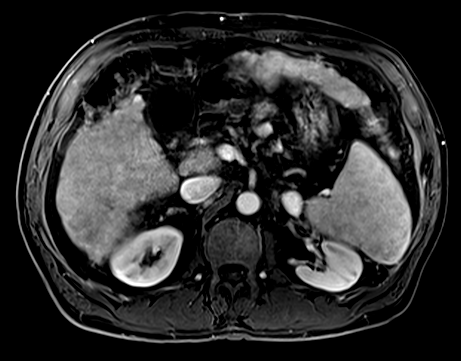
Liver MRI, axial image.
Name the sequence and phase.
T1 fat-sat after contrast, portal venous phase.
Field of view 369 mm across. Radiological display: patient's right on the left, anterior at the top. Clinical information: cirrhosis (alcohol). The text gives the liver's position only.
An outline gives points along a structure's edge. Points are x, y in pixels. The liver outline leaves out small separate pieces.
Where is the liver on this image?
The outline of the liver runs through (133, 96) (137, 96) (140, 99) (138, 117) (147, 130) (149, 137) (157, 145) (159, 153) (177, 178) (177, 186) (168, 191) (153, 191) (144, 196) (129, 211) (131, 231) (128, 237) (117, 243) (101, 261) (98, 261) (95, 260) (89, 252) (72, 237) (64, 223) (58, 202) (59, 179) (71, 141) (79, 133) (104, 121) (121, 102). Another part of it: (244, 51) (260, 57) (271, 51) (281, 56) (291, 57) (293, 59) (322, 66) (333, 71) (342, 79) (357, 86) (365, 94) (368, 102) (359, 105) (343, 104) (333, 95) (322, 89) (319, 80) (310, 79) (304, 74) (290, 76) (282, 73) (280, 68) (276, 71) (275, 81) (272, 84) (268, 84) (258, 77) (255, 68) (248, 65) (248, 61) (243, 56) (236, 56). A separate part of the liver in this plane: (202, 148) (208, 148) (211, 151) (218, 161) (218, 166) (215, 169) (205, 172) (190, 171) (186, 175) (181, 175) (179, 173) (179, 163) (183, 161) (188, 154) (196, 149).